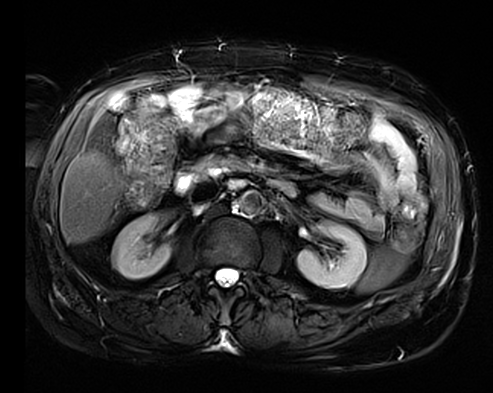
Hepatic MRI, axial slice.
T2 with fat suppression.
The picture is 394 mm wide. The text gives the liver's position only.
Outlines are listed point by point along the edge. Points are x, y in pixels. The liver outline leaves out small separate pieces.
Liver outline: 89,152 96,153 104,158 116,169 120,179 120,187 107,222 104,226 94,236 73,242 65,231 62,219 62,195 64,191 64,182 70,167.